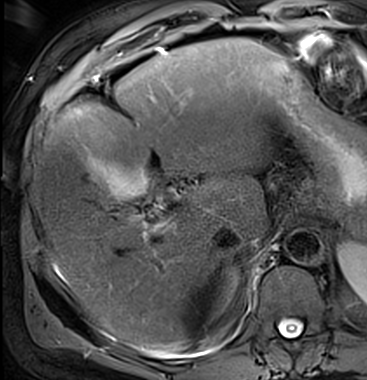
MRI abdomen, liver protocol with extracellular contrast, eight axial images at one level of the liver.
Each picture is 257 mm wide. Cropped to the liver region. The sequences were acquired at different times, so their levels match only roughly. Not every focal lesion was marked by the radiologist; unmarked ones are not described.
Image 1: T2 with fat suppression. A 32 mm lesion in segment 4 is slightly brighter than the liver on T2.
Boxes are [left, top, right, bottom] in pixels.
Position of the lesion: [88, 117, 122, 153].
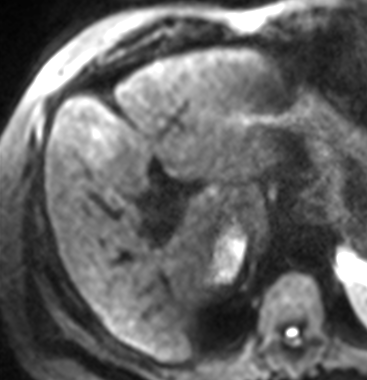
Image 2: Diffusion-weighted, high b-value (b = 800 s/mm²). The lesion is mildly hyperintense on high b-value diffusion. The lesion lies within [91, 124, 120, 159].
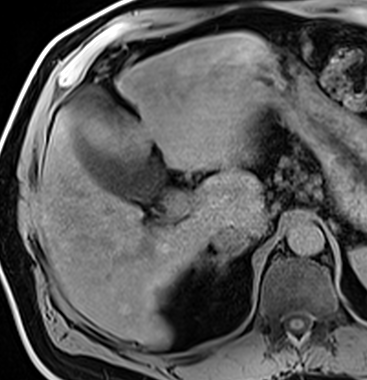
Image 3: Fat-suppressed T1 before contrast. The lesion has nearly the same signal as the liver on pre-contrast T1. Bounding box of the lesion: [86, 121, 115, 155].
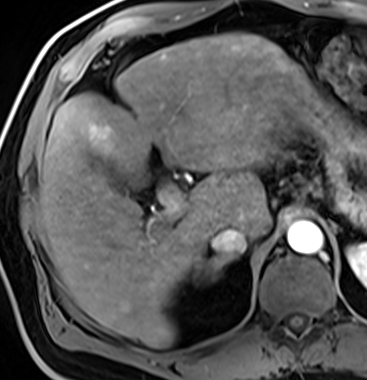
Image 4: First of three arterial acquisitions.
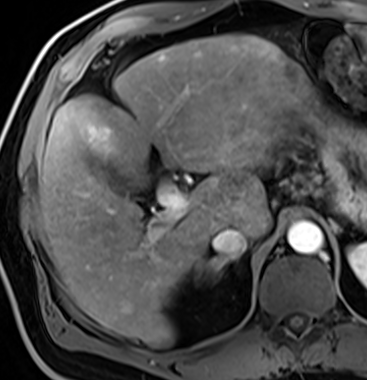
Image 5: Second of three arterial acquisitions.
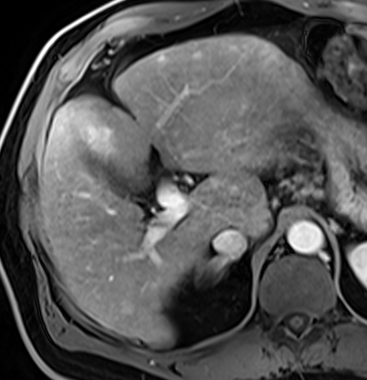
Image 6: Arterial phase, third of three in one breath-hold. The lesion shows arterial phase hyperenhancement. Bounding box of the lesion: [82, 126, 112, 161].
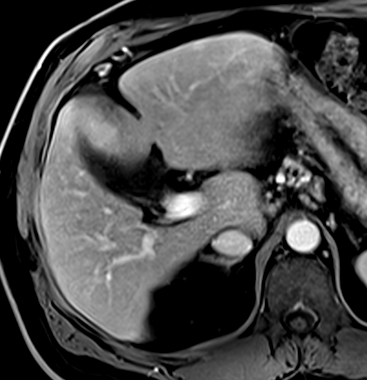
Image 7: T1 fat-sat after contrast, portal venous phase. The lesion remains hyperintense to the liver in the portal venous phase without washout. Position of the lesion: [89, 119, 118, 153].
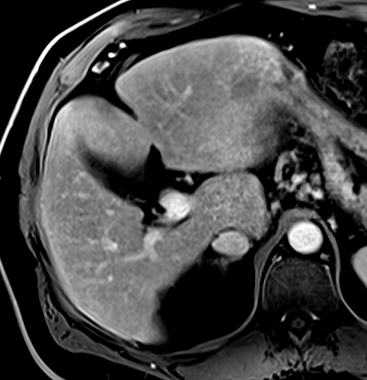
Image 8: Fat-suppressed T1, delayed phase. The lesion has nearly the same signal as the liver in the delayed phase. The lesion lies within [90, 124, 118, 154].
The radiologist also recorded an enhancing capsule in the delayed phase. Washout in the delayed phase was recorded for this lesion and is subtle at most on these images. Major features: arterial phase hyperenhancement, washout and an enhancing capsule. LI-RADS category LR-5 (definitely HCC). HCC by imaging criteria.